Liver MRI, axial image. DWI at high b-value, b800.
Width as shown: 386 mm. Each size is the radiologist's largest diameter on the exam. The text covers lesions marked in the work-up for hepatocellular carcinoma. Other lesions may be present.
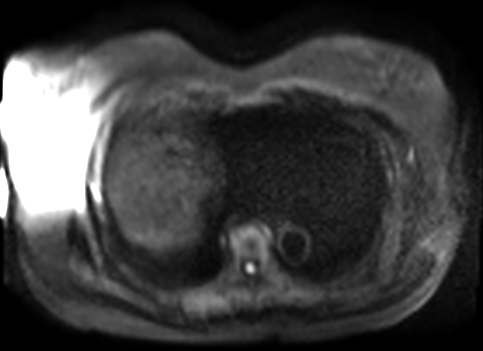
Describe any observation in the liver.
No hepatocellular carcinoma was diagnosed in this patient. No cirrhosis was recorded.